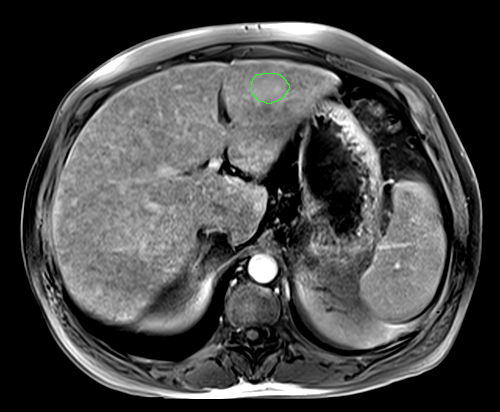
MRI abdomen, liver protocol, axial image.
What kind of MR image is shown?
Delayed phase T1 with fat suppression.
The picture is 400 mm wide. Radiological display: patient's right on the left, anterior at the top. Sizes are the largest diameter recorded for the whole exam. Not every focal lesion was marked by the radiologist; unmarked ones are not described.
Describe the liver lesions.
There is an observation of 42 mm in segment 3. It has nearly the same signal as the liver in the delayed phase. This slice passes off its center. An enhancing capsule in the delayed phase was recorded for this lesion. Washout in the delayed phase was recorded for this lesion and is subtle at most on this image.
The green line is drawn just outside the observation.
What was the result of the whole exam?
On the whole exam it was read as LI-RADS category LR-5 (definitely HCC). HCC by imaging criteria.